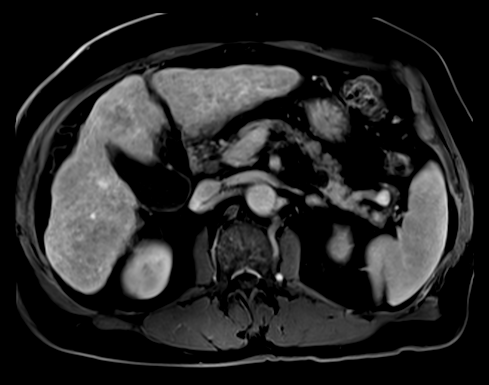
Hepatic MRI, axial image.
T1 fat-sat after contrast, delayed phase.
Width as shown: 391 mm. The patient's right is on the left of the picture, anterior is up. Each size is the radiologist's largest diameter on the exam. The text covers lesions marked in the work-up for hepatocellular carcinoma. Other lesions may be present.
FINDINGS: This image shows a lesion of 45 mm in segment IV. It is partly darker than the liver in the delayed phase (subtle washout).
Summary: Reading of the full exam: LR-5, definitely HCC. HCC by imaging criteria.